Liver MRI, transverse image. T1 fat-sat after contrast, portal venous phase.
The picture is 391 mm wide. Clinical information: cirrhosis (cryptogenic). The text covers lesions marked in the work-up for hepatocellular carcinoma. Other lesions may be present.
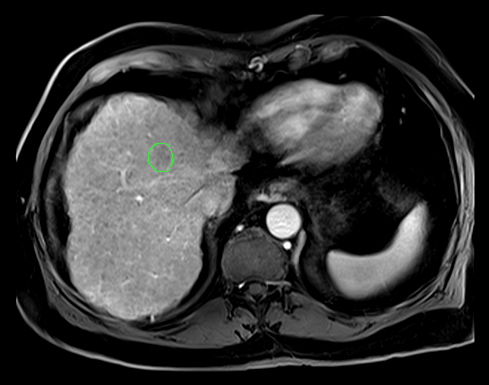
A 31 mm mass in segment 4 is seen. It washes out in the portal venous phase. This slice passes off its center. The radiologist also recorded an enhancing capsule in the portal venous phase.
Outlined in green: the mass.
Reading of the full exam: LR-5 (definitely HCC). Diagnosed as hepatocellular carcinoma on imaging.